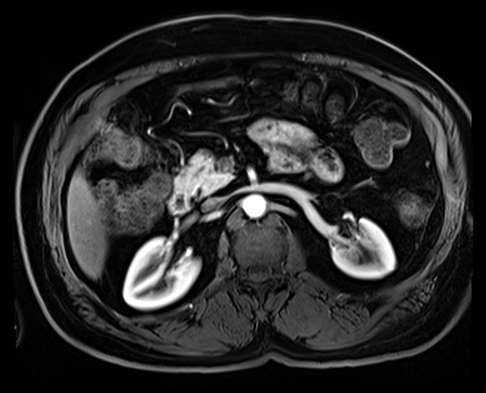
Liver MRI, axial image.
T1 fat-sat after contrast, arterial phase.
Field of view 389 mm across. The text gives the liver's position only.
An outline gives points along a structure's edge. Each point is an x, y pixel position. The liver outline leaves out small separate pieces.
The outline of the liver runs through 78,174 83,183 92,193 102,216 101,266 96,275 90,273 81,263 78,257 74,238 72,236 69,207 71,205 72,184. A separate part of the liver in this plane: 229,78 235,78 237,81 230,85 211,86 199,91 180,92 178,94 174,94 172,92 172,90 180,87 214,83 216,81.